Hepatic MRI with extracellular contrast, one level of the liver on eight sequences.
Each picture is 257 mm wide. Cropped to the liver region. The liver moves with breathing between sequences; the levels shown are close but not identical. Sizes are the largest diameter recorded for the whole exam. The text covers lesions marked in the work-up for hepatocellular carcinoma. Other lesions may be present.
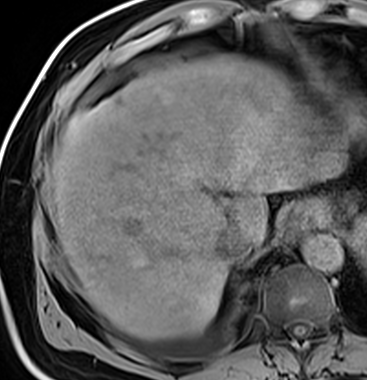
Image 1: Fat-suppressed T1 before contrast. A segment II lesion is about isointense to the liver on pre-contrast T1.
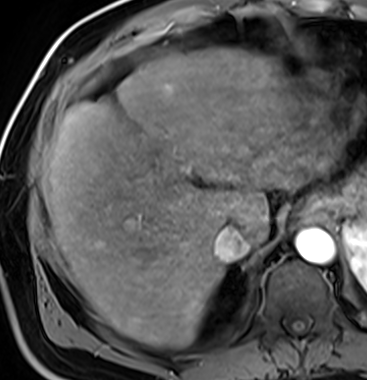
Image 2: Arterial phase, first of three in one breath-hold.
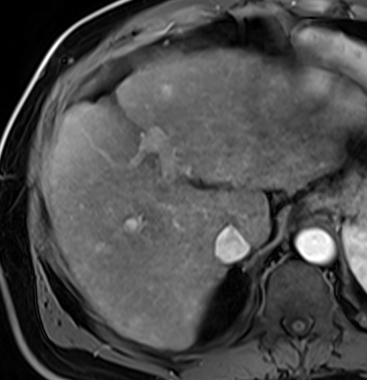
Image 3: Second of three arterial acquisitions.
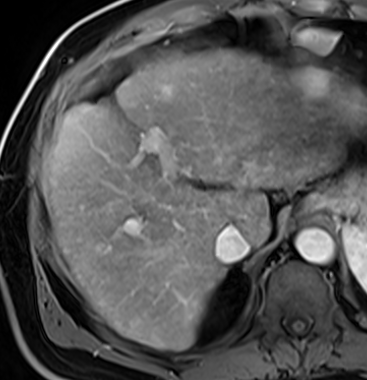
Image 4: Arterial phase, third of three in one breath-hold. The lesion shows arterial phase hyperenhancement.
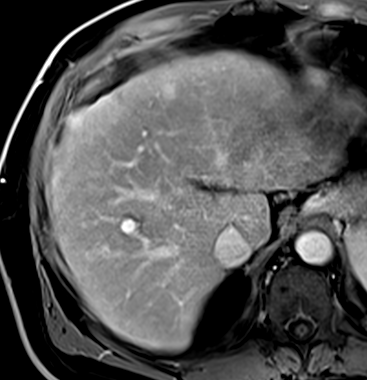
Image 5: Portal venous phase T1 with fat suppression. The lesion stays brighter than the liver in the portal venous phase (no washout) and shows no capsule.
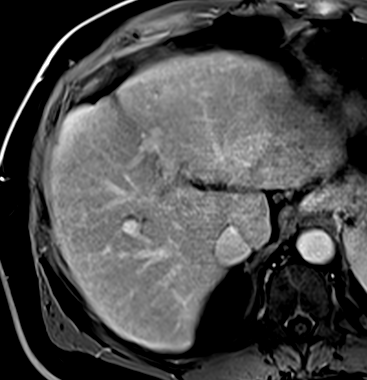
Image 6: Fat-suppressed T1, delayed phase. The lesion does not wash out in the delayed phase.
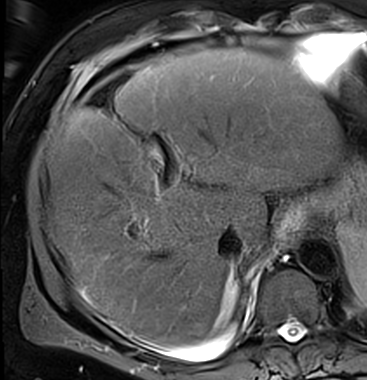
Image 7: T2 fat-sat. The lesion cannot be told from the liver on T2.
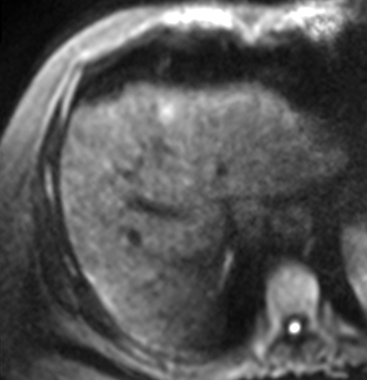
Image 8: Diffusion-weighted, high b-value, b800. The lesion is hyperintense on high b-value diffusion.
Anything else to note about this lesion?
It is cut away from its widest part on these views.
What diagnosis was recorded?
Lesion in segment II. Major features: arterial phase hyperenhancement. LI-RADS category LR-4 (probably HCC). The major features alone give LR-3; ancillary features allow a step up to LR-4. The radiologist's working diagnosis was a dysplastic nodule.